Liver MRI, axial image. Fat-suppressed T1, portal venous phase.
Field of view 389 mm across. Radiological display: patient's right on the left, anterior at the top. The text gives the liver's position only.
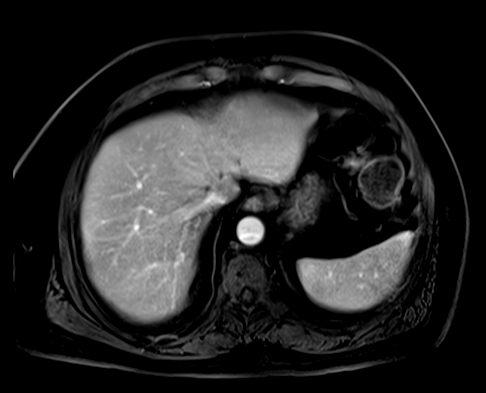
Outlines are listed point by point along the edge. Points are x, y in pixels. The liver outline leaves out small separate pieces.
The liver's border passes through 236,95 266,95 270,98 282,99 315,113 313,121 306,133 306,138 303,141 300,154 294,168 283,180 279,183 273,184 257,180 246,174 237,174 232,178 236,187 236,192 230,199 222,196 216,190 205,193 202,199 202,211 211,211 211,217 196,248 193,273 183,308 180,312 165,318 151,319 148,321 133,321 115,310 104,299 87,269 86,239 84,237 83,224 83,200 89,173 92,170 99,151 106,142 111,141 121,132 142,120 164,116 166,114 192,113 194,111 208,108 224,99.